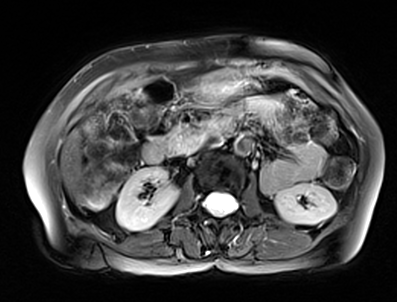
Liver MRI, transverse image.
Fat-suppressed T2.
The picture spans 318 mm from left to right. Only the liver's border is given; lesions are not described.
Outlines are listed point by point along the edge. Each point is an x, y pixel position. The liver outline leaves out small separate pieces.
The liver's border passes through 74,130 79,130 81,132 81,169 79,171 79,191 76,194 71,191 62,171 63,146 67,137.